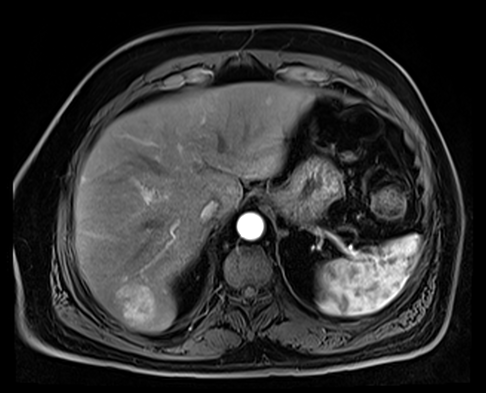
Liver MRI, axial slice.
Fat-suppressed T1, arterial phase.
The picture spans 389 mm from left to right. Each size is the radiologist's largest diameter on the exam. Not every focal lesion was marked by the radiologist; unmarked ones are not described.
A lesion of 50 mm in segments 6 and 7 is seen. It shows arterial phase hyperenhancement. It is cut away from its widest part here. This image shows a lesion of 14 mm in segment 1. It enhances more than the liver in the arterial phase. It is cut away from its widest part here. Whole exam. The lesion in segments 6 and 7: LR-5, HCC by imaging. The lesion in segment 1: LR-5, HCC by imaging.